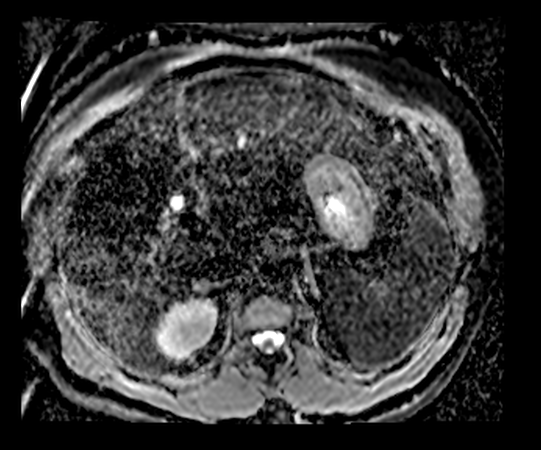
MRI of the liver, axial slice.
Apparent diffusion coefficient map.
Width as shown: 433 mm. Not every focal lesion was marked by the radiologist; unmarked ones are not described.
{"impression": "No HCC was found on this exam. Background: cirrhosis."}